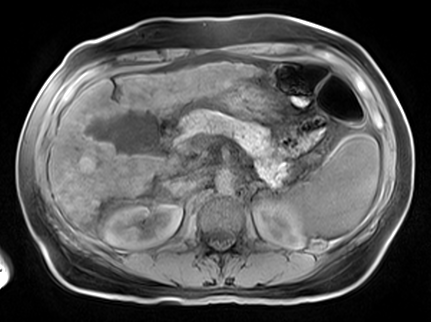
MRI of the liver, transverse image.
Unenhanced T1 fat-sat.
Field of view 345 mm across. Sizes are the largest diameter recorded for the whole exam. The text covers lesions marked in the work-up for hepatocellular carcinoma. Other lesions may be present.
{"findings": "A 16 mm lesion in segment V is seen. It has high signal on pre-contrast T1.",
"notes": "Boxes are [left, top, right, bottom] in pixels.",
"position": "Position of the lesion: [80, 157, 95, 174].", "impression": "With all sequences, the radiologist's category is LI-RADS category LR-3 (intermediate probability of malignancy). Recorded as a presumed dysplastic nodule; not diagnosed as HCC."}